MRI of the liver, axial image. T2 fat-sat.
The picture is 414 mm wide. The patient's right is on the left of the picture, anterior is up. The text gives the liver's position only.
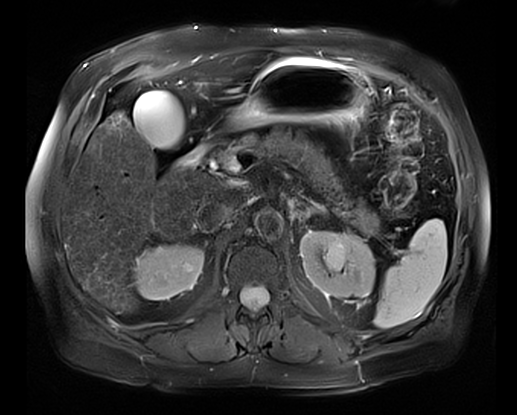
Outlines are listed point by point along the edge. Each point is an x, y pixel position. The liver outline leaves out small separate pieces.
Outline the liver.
Liver outline: (117, 114) (123, 114) (128, 127) (141, 138) (152, 160) (152, 180) (148, 196) (148, 209) (146, 211) (146, 224) (148, 226) (148, 231) (143, 243) (132, 257) (131, 264) (129, 266) (129, 283) (134, 297) (134, 303) (130, 307) (116, 307) (92, 293) (88, 285) (83, 281) (73, 267) (69, 258) (68, 247) (63, 236) (63, 222) (65, 220) (64, 210) (68, 189) (86, 156) (86, 151) (95, 133) (106, 122) (108, 122) (111, 117).